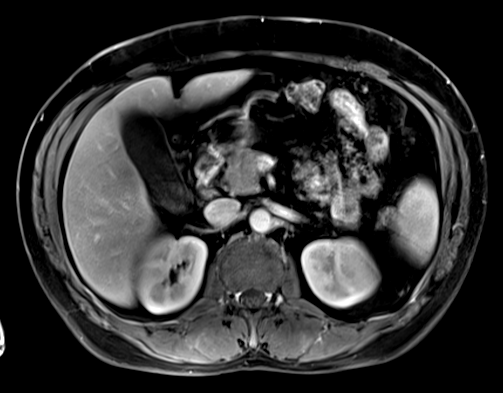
MRI abdomen, liver protocol, transverse image.
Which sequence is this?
Fat-suppressed T1, portal venous phase.
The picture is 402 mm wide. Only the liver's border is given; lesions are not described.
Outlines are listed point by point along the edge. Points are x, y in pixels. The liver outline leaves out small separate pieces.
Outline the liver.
The liver's border passes through (157, 79) (167, 81) (171, 91) (170, 95) (163, 101) (153, 105) (134, 102) (125, 105) (116, 112) (116, 131) (120, 149) (138, 180) (146, 206) (152, 214) (150, 229) (143, 249) (134, 267) (132, 276) (132, 305) (125, 306) (113, 301) (92, 286) (85, 279) (83, 272) (79, 267) (70, 245) (68, 230) (66, 227) (64, 214) (65, 183) (73, 155) (76, 151) (80, 138) (97, 113) (112, 103) (129, 88) (152, 82). Another part of it: (234, 72) (247, 72) (247, 74) (243, 80) (233, 88) (218, 95) (198, 99) (191, 99) (186, 96) (186, 88) (194, 79) (214, 76) (221, 73) (228, 73) (231, 75).